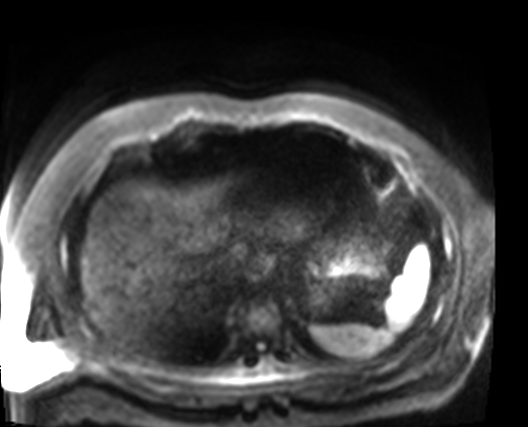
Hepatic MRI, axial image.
DWI at high b-value (b = 800).
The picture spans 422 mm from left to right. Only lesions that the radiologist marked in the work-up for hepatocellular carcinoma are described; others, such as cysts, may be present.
Impression: No HCC was found on this exam. Known cirrhosis.